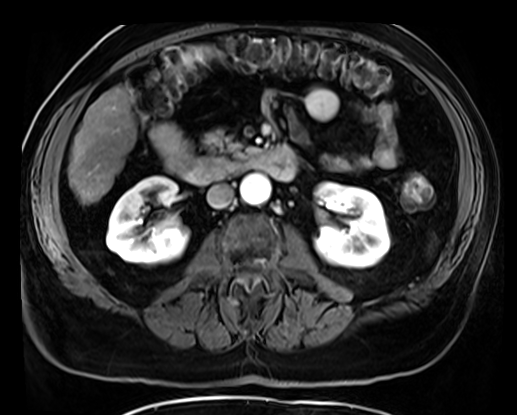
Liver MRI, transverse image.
Fat-suppressed T1, arterial phase.
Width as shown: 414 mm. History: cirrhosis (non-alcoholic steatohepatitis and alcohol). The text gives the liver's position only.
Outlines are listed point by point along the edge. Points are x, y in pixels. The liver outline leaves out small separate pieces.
The liver's border passes through (118, 88) (120, 88) (124, 94) (127, 101) (128, 114) (134, 123) (133, 142) (123, 153) (121, 157) (121, 165) (111, 176) (108, 186) (104, 192) (94, 202) (87, 202) (72, 184) (72, 159) (76, 147) (76, 138) (88, 117) (90, 108) (102, 97).